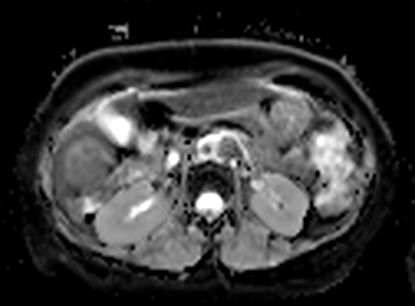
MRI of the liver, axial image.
ADC map.
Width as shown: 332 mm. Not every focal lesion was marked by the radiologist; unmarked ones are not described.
- Findings: This image shows a mass of 47 mm in segment V. It is bright on the ADC map.